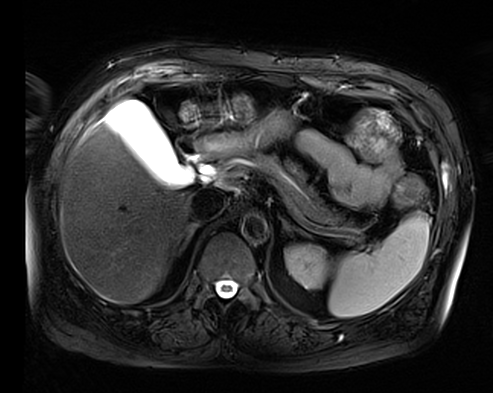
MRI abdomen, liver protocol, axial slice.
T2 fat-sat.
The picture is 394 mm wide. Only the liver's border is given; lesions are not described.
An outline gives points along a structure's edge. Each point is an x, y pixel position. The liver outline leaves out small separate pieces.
The outline of the liver runs through 102,123 111,140 120,150 122,150 128,160 139,170 140,173 158,190 167,194 187,194 189,196 184,204 180,220 178,222 177,236 171,251 169,266 165,278 151,294 138,300 119,300 106,294 85,274 68,248 67,241 65,239 64,216 62,213 62,195 64,191 65,175 73,156.